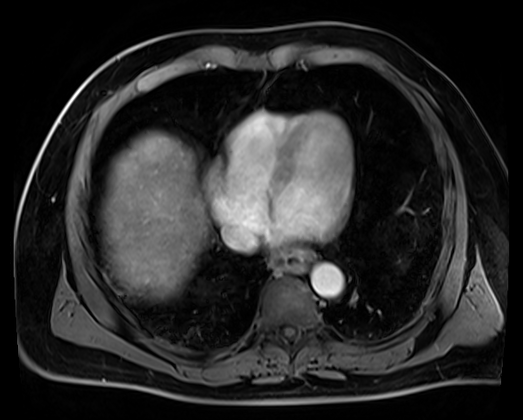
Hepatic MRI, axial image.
T1 fat-sat after contrast, arterial phase.
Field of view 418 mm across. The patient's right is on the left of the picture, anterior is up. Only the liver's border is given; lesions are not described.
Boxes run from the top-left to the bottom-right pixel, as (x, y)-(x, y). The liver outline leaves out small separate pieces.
Bounding box of the liver: (111, 137)-(197, 287).